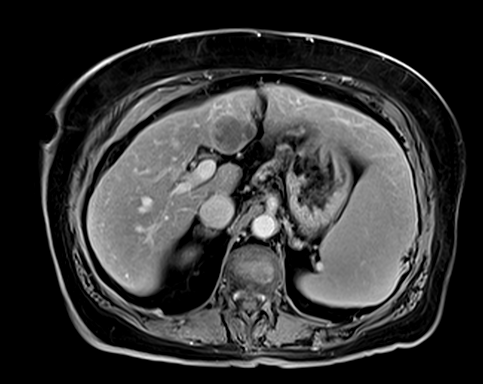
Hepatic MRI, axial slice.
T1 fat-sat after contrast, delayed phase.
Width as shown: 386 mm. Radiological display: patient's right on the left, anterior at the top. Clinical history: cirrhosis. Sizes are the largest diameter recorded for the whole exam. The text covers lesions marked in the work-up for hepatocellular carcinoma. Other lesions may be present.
Description: 44 mm segment IV mass. It shows washout in the delayed phase. The radiologist also recorded an enhancing capsule in the delayed phase.
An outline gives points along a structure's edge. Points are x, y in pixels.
The outline of the mass runs through 222,114 249,121 255,127 254,135 234,152 221,152 213,145 210,139 210,131 212,126.
Summary: With all sequences, the radiologist's category is LR-5, definitely HCC. HCC by imaging criteria.